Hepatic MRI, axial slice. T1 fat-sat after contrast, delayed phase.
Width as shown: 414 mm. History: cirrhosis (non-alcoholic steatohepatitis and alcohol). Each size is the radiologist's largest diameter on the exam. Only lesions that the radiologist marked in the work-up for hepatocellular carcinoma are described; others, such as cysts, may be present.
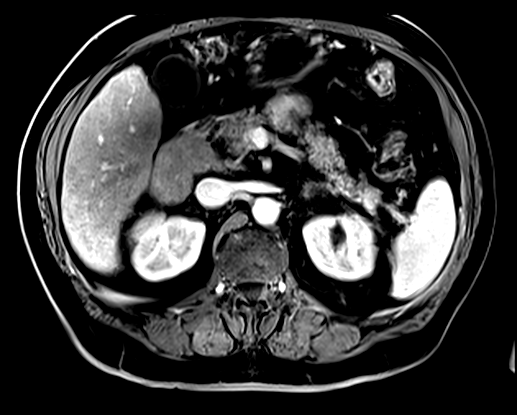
{"findings": "Lesion of 12 mm in segment 6. It is partly darker than the liver in the delayed phase (subtle washout) and shows no capsule.",
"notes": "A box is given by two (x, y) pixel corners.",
"position": "Bounding box of the lesion: (117, 208)-(125, 220).", "impression": "On the whole exam it was read as LI-RADS category LR-5 (definitely HCC). HCC by imaging criteria."}